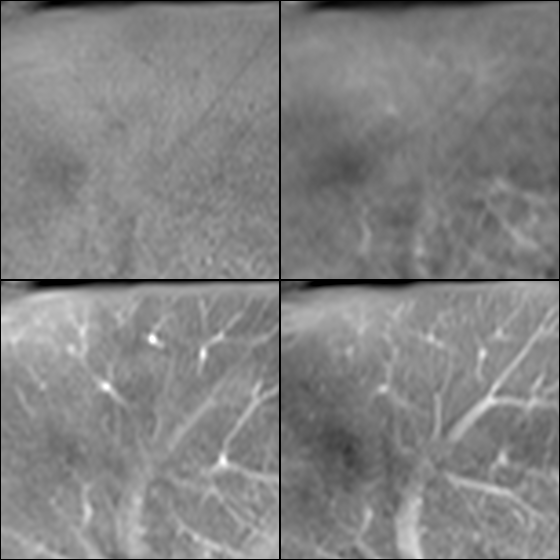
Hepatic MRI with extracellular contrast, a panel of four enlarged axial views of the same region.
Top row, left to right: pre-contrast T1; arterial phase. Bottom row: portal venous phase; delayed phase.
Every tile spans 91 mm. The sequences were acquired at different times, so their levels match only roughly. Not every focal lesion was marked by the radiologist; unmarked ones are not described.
Conclusion: No HCC was found on this exam. Background: cirrhosis.